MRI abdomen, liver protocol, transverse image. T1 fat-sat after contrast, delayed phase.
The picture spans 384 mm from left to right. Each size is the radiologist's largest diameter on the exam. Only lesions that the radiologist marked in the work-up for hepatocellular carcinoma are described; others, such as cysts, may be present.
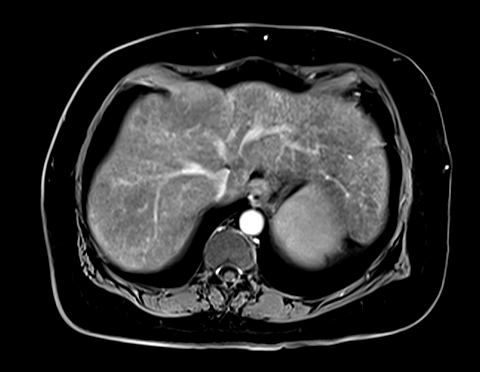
No hepatocellular carcinoma was diagnosed in this patient. Background: cirrhosis.